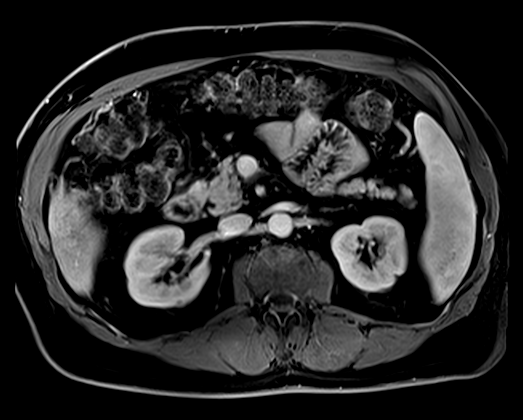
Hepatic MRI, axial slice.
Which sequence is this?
Fat-suppressed T1, portal venous phase.
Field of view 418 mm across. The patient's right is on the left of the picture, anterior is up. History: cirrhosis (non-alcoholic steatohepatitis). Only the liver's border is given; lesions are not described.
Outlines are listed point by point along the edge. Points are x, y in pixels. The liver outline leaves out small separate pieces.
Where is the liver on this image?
The liver's border passes through 55,198 59,199 74,213 89,223 99,236 99,250 91,266 89,287 82,291 78,291 69,282 58,258 55,234 52,228 52,205.